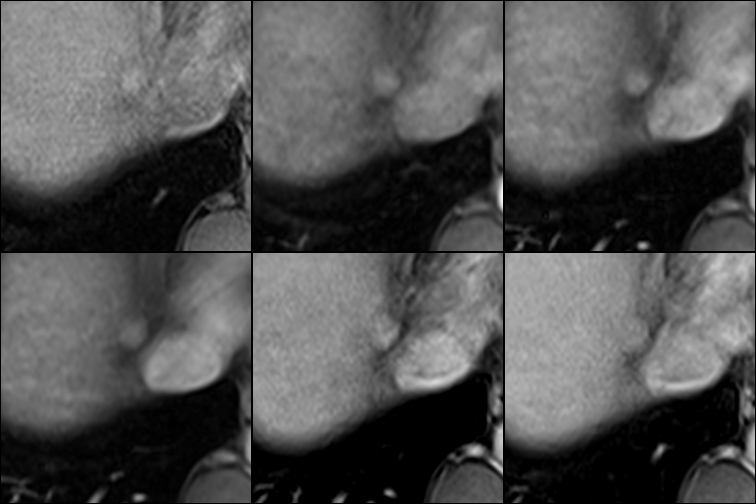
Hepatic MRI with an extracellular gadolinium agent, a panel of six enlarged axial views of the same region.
Tiles from left to right. Upper row: pre-contrast T1; arterial phase, first of three in one breath-hold; second of three arterial acquisitions. Lower row: third of three arterial acquisitions; portal venous phase; delayed phase.
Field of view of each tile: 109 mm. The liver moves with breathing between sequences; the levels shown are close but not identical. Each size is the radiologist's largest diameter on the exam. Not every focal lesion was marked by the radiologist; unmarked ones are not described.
Description: A 16 mm lesion in segment 8 is seen. It has high signal on pre-contrast T1. It is hyperintense in the arterial phase. It is brighter than the liver in the portal venous phase. It shows washout in the delayed phase. The radiologist also recorded an enhancing capsule.
Impression: 16 mm segment 8 lesion. Major features: arterial phase hyperenhancement, washout and an enhancing capsule. LR-5 (definitely HCC). Diagnosed as hepatocellular carcinoma on imaging.